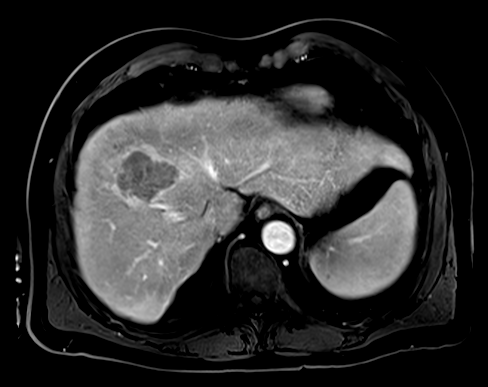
MRI abdomen, liver protocol, axial slice.
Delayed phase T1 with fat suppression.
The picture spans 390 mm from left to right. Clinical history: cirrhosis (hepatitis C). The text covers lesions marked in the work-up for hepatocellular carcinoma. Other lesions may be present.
An observation of 70 mm in segment 8 is seen. It washes out in the delayed phase and is bordered by an enhancing capsule. It is cut away from its widest part here.
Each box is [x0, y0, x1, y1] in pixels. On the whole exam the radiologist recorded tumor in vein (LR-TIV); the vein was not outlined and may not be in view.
Position of the observation: [114, 147, 177, 204]. Recorded diagnosis: HCC.